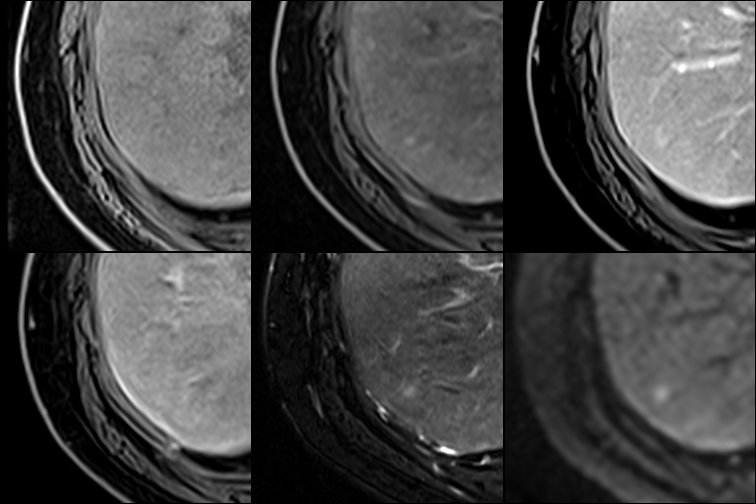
MRI of the liver with an extracellular gadolinium agent, a panel of six enlarged axial views of the same region.
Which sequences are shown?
Tiles from left to right. Upper row: pre-contrast T1; arterial phase; portal venous phase. Lower row: delayed phase; fat-suppressed T2; high-b DWI.
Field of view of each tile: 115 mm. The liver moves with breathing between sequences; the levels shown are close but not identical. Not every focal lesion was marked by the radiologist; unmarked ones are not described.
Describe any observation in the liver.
This image shows an observation of 6 mm in segment VI. It shows arterial phase hyperenhancement. It stays brighter than the liver in the portal venous phase (no washout) and has no enhancing capsule. It has high signal on T2. It is brighter than the liver on high b-value diffusion. It has no correlate on pre-contrast T1 or in the delayed phase.
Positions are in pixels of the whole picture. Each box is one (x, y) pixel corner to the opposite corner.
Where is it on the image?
On the arterial phase tile, the observation lies within (406, 138) to (414, 144).
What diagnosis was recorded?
Observation of 6 mm in segment VI. Major features: arterial phase hyperenhancement. LR-4, probably HCC. The major features alone give LR-3; ancillary features allow a step up to LR-4. The radiologist's working diagnosis was a dysplastic nodule.